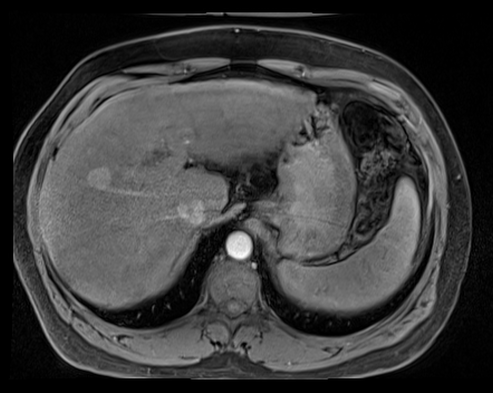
Liver MRI, axial image.
Fat-suppressed T1, arterial phase.
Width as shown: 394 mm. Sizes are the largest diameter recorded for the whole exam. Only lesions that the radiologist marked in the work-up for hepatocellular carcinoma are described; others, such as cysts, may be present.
Description: This image shows a segment 8 lesion. It is hyperenhancing in the arterial phase.
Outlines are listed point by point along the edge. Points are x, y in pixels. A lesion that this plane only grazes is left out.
Outline of the lesion: 98,167 105,167 107,169 111,183 111,189 104,191 88,189 82,186 81,180 85,175 90,170.
Conclusion: With all sequences, the radiologist's category is LR-5 (definitely HCC). HCC by imaging criteria.